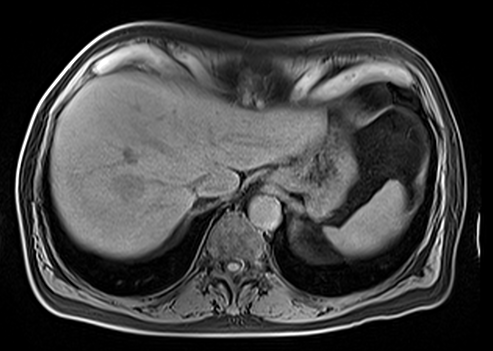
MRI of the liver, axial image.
Pre-contrast T1 with fat suppression.
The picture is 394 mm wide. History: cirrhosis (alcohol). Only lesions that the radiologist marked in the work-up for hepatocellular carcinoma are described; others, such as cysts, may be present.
- Findings: Lesion of 30 mm in segment 7. It is darker than the liver on pre-contrast T1.
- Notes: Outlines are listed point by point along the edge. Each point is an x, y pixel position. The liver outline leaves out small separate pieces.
- Impression: Reading of the full exam: LI-RADS category LR-5 (definitely HCC). Biopsy: poorly differentiated hepatocellular carcinoma.
Liver outline: 112,72 155,72 166,77 173,77 182,82 194,83 216,94 227,97 237,104 246,105 248,107 285,107 287,105 305,105 307,107 318,108 320,110 324,110 320,138 317,146 310,153 286,164 251,165 249,167 243,167 240,170 240,190 236,195 229,196 227,198 201,198 194,201 190,209 179,221 171,234 152,254 144,259 124,260 116,257 99,256 89,250 74,235 69,227 66,226 66,223 63,221 63,218 60,217 60,213 58,212 58,204 52,191 52,124 60,108 74,91 78,90 86,82 92,80 97,75 110,74.